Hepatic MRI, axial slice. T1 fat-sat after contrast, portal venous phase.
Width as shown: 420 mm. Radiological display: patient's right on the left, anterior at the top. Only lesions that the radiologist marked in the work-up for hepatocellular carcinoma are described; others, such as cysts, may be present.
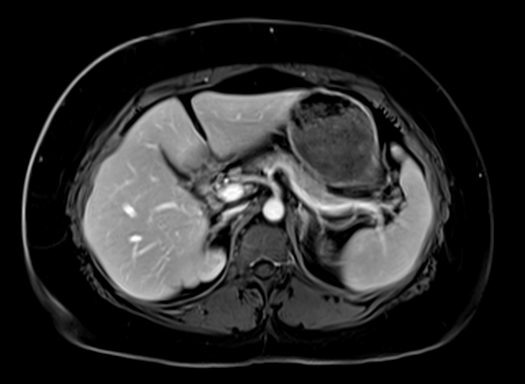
FINDINGS: A 14 mm observation in segment 5 is seen. It is darker than the liver in the portal venous phase and has no enhancing capsule.
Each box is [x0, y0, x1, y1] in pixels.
Position of the observation: [197, 204, 207, 216].
Impression: With all sequences, the radiologist's category is LR-2 (probably benign). Final label: hemangioma.